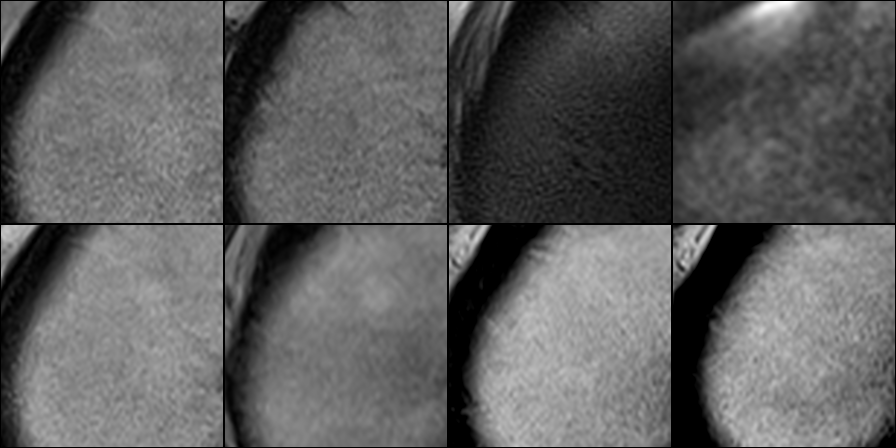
MRI abdomen, liver protocol with an extracellular gadolinium agent, a panel of eight enlarged axial views of the same region.
Top row, left to right: in-phase T1; opposed-phase T1; fat-suppressed T2; high-b DWI. Bottom row: pre-contrast T1; arterial phase; portal venous phase; delayed phase.
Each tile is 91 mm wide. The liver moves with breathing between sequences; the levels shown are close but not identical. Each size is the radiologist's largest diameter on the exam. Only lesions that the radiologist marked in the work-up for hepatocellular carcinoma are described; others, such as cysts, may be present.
- Findings: A 15 mm segment VIII lesion is seen. It is mildly hyperintense on pre-contrast T1. It shows arterial phase hyperenhancement. It has no correlate on T2, on high b-value diffusion, in the portal venous phase or in the delayed phase.
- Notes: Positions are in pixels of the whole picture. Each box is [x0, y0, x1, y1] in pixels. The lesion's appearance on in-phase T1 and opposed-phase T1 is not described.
- Position: Position of the lesion on the pre-contrast T1 tile: [140, 283, 165, 305].
- Impression: 15 mm lesion in segment VIII. Major LI-RADS features recorded: arterial phase hyperenhancement. LI-RADS category LR-3 (intermediate probability of malignancy). The radiologist's working diagnosis was a dysplastic nodule.